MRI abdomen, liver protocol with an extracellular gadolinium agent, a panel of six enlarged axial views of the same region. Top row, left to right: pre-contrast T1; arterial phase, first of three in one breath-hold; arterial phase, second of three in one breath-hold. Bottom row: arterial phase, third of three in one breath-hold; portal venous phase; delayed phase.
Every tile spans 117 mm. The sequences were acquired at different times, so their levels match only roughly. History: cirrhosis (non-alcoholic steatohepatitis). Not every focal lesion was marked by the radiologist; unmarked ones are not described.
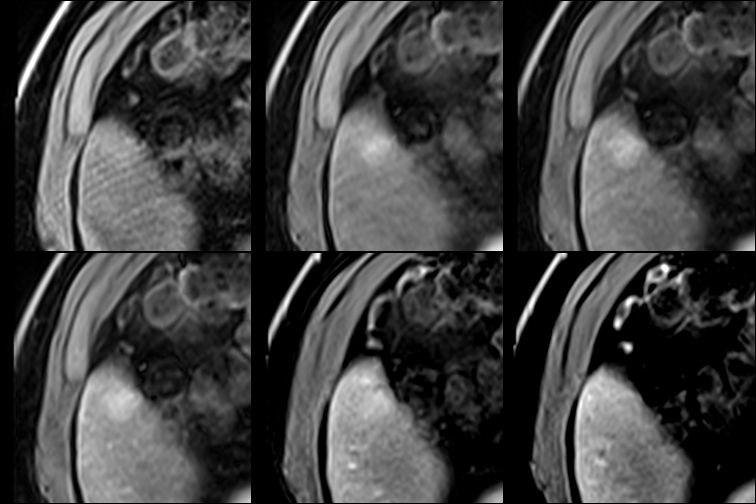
A lesion of 18 mm in segment 5 is seen. It can be seen on pre-contrast T1. It shows arterial phase hyperenhancement. It stays brighter than the liver in the portal venous phase (no washout) and has no enhancing capsule. It shows no washout in the delayed phase. Major LI-RADS features recorded: arterial phase hyperenhancement. LR-4 (probably HCC). The major features alone give LR-3; ancillary features allow a step up to LR-4. Recorded as a presumed dysplastic nodule; not diagnosed as HCC.